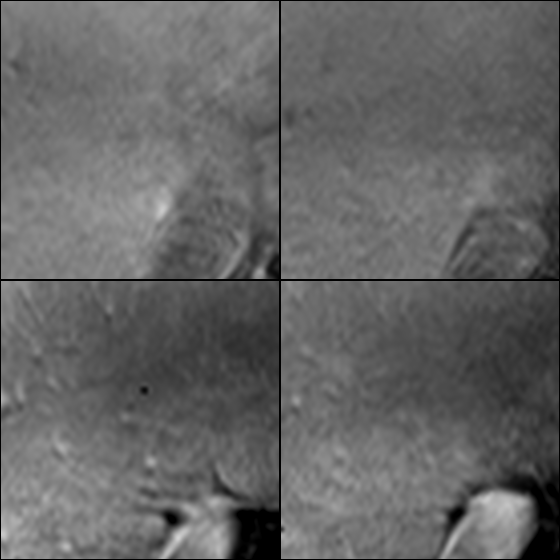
MRI abdomen, liver protocol with extracellular contrast, a panel of four enlarged axial views of the same region.
Top row, left to right: pre-contrast T1; arterial phase. Bottom row: portal venous phase; delayed phase.
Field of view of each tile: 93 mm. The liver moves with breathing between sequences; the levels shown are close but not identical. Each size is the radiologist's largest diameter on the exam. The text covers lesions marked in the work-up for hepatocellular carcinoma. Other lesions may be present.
No hepatocellular carcinoma was diagnosed in this patient. Known cirrhosis.